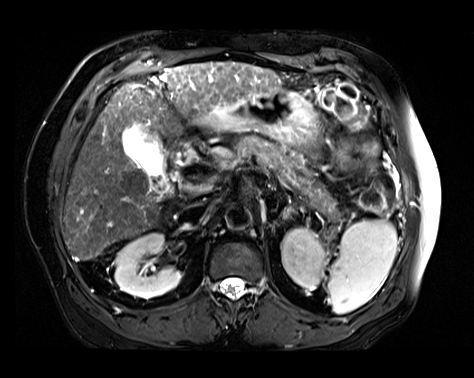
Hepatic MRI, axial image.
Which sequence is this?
Fat-suppressed T2.
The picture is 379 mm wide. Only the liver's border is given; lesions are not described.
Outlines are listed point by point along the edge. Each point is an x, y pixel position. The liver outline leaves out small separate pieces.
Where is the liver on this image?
The outline of the liver runs through 135,86 161,97 175,111 184,122 185,126 182,130 176,133 166,135 154,121 131,117 122,121 116,127 113,131 116,146 122,156 133,164 142,179 142,188 145,195 154,206 151,221 148,226 140,226 130,235 110,239 95,254 81,257 72,250 70,240 66,232 66,199 71,188 72,180 79,169 80,161 86,145 102,117 122,92 129,87. A separate part of the liver in this plane: 199,65 232,65 237,67 254,68 268,72 277,82 254,87 248,92 232,100 221,102 201,117 190,120 167,90 165,69.